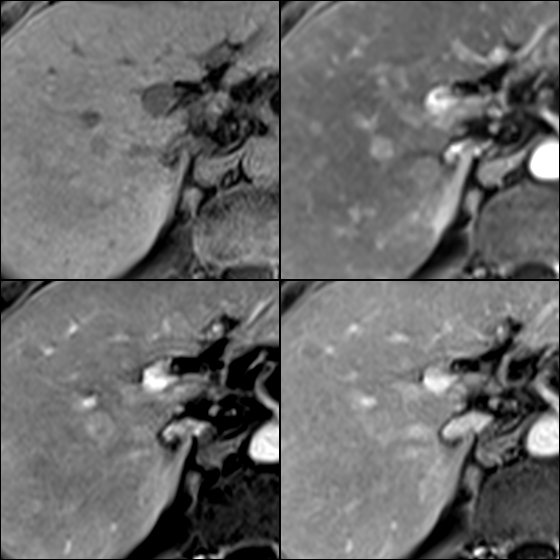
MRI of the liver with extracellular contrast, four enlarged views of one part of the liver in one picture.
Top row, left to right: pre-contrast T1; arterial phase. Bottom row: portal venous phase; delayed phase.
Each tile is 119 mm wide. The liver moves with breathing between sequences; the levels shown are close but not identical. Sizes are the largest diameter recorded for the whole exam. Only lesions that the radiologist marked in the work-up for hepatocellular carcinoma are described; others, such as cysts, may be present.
There is a 16 mm segment VIII nodule. It has low signal on pre-contrast T1. It enhances more than the liver in the arterial phase. It shows no washout in the portal venous phase. It shows no washout in the delayed phase and is bordered by an enhancing capsule. Recorded as hepatocellular carcinoma.